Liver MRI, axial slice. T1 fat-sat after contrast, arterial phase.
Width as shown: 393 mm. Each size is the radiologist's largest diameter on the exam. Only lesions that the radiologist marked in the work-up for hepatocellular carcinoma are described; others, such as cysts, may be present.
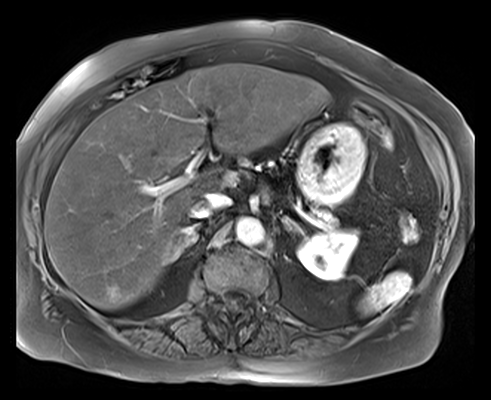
- Findings: 1.6 cm segment VII lesion. It enhances more than the liver in the arterial phase.
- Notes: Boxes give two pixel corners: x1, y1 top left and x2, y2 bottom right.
- Position: Bounding box of the lesion: x1=107 y1=286 x2=121 y2=301.
- Impression: With all sequences, the radiologist's category is LI-RADS category LR-5 (definitely HCC). HCC by imaging criteria.